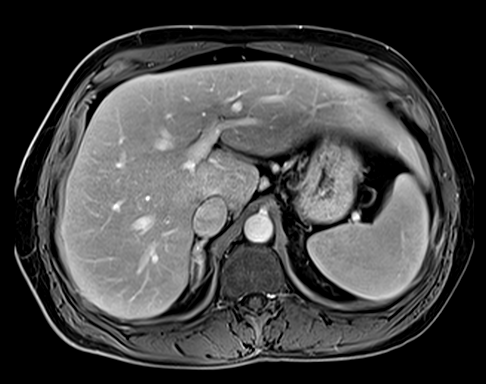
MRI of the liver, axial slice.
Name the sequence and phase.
T1 fat-sat after contrast, portal venous phase.
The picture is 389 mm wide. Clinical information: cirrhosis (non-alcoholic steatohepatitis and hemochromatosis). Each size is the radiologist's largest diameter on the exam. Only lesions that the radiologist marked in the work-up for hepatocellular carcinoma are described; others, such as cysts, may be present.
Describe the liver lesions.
No hepatocellular carcinoma was diagnosed in this patient.